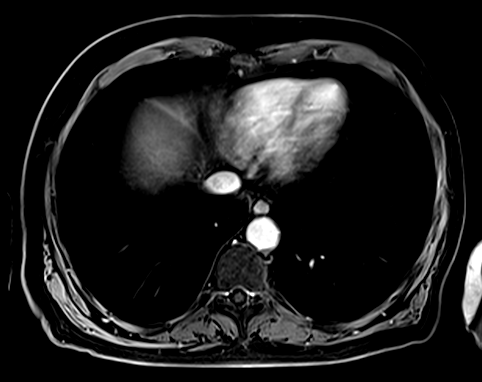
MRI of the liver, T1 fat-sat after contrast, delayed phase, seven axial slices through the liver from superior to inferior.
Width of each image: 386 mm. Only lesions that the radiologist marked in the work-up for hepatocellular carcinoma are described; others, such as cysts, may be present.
1.
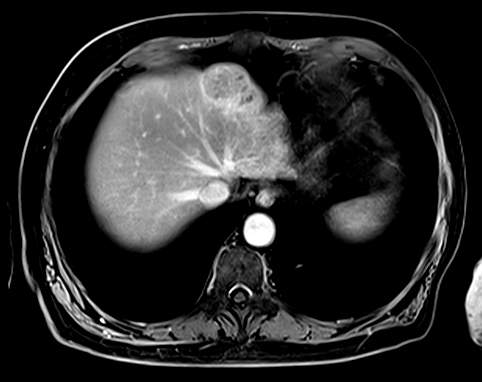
2.
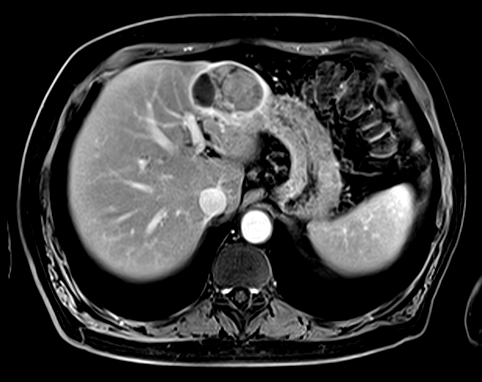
3. A lesion of 62 mm in segments 2 and 3 shows washout in the delayed phase and is bordered by an enhancing capsule.
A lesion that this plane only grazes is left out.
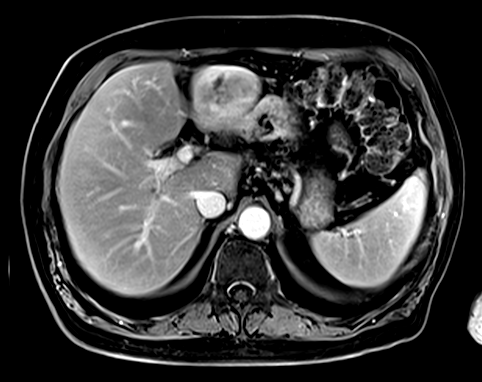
4. The lesion is seen again.
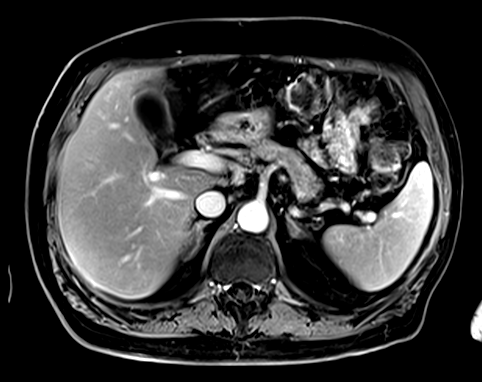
5.
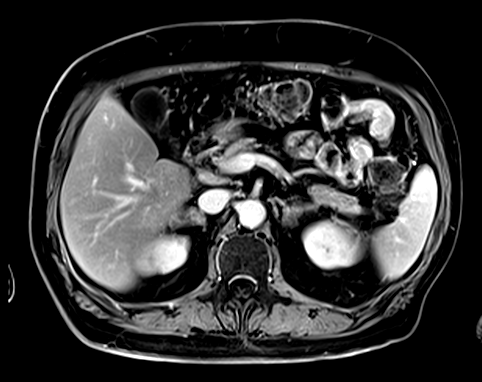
6.
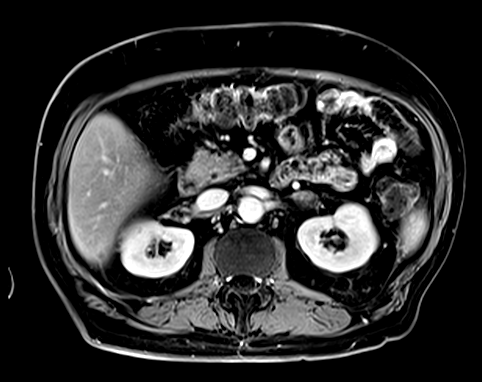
7.
Marked on the whole exam (one): lesion of 62 mm in segments 2 and 3, LR-5, HCC by imaging. Recorded pattern: single tumor; Barcelona criteria: early stage. Background: cirrhosis. Background liver as recorded for the exam: mild cirrhotic distortion and varices as a sign of portal hypertension.